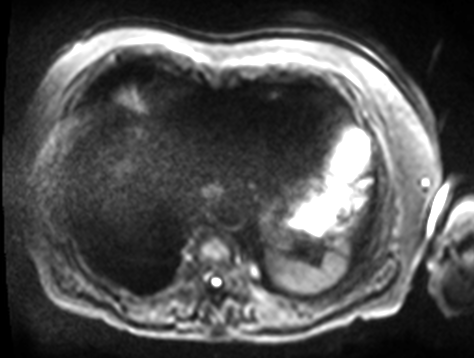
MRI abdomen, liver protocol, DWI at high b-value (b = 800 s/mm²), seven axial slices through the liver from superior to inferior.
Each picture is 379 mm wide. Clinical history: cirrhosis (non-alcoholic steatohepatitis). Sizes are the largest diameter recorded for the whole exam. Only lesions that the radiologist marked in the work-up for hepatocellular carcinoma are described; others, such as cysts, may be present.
Image 1
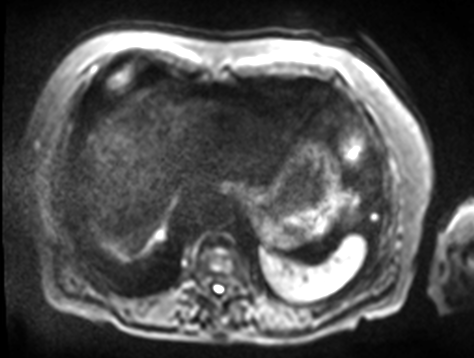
Image 2
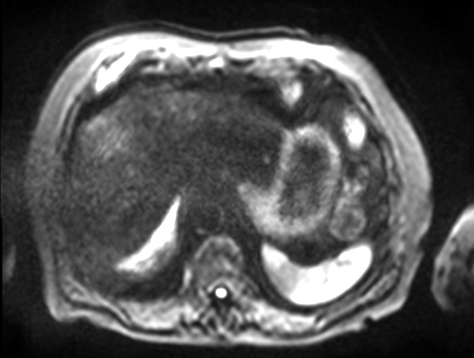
Image 3
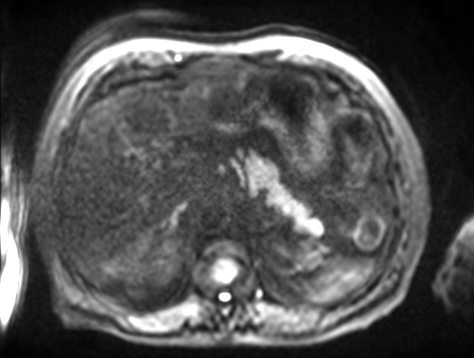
Image 4
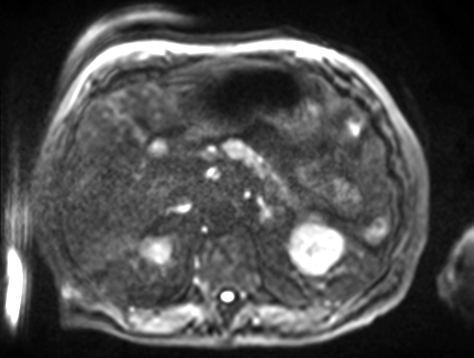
Image 5
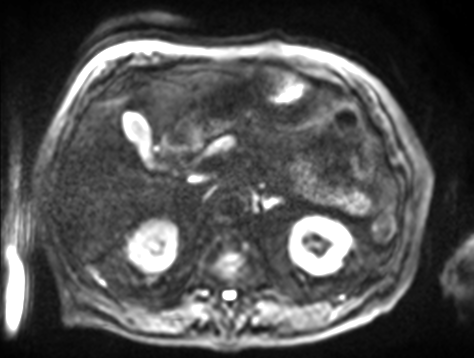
Image 6
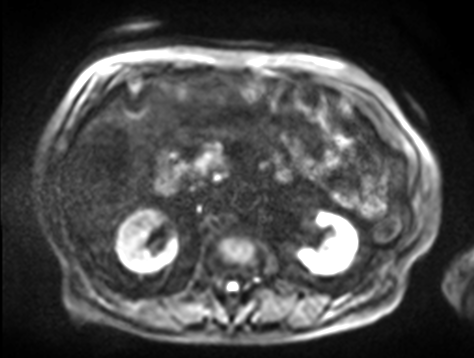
Image 7
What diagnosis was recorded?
This patient had no HCC.